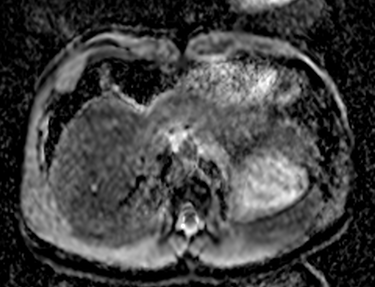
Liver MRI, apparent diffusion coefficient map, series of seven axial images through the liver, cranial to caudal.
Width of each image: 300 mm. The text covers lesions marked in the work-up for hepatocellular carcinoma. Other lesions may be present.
(1/7)
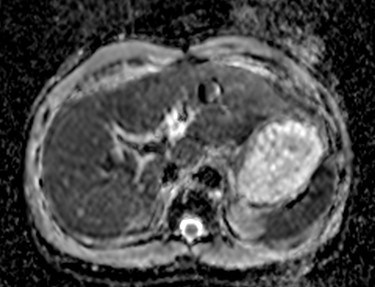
(2/7) An observation of 14 mm in segment V is visible on the ADC map. An 18 mm observation in segment II is visible on the ADC map.
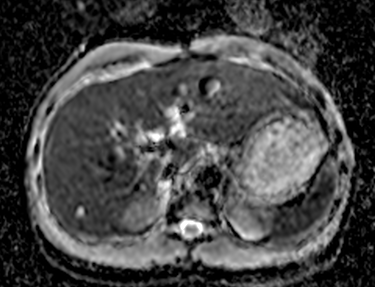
(3/7) The observation in segment V is seen again. An observation of 12 mm in segment II is visible on the ADC map. The 18 mm observation in segment II is seen again.
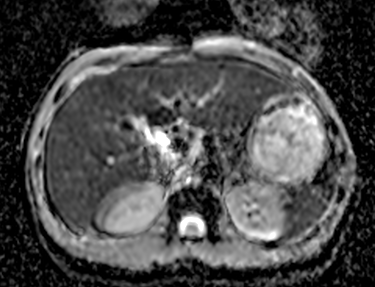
(4/7)
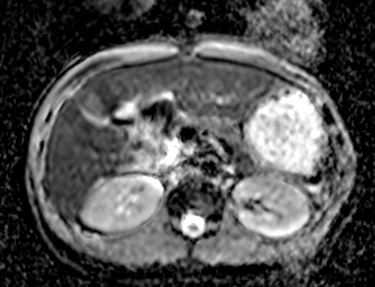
(5/7)
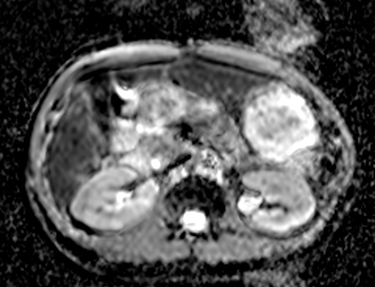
(6/7)
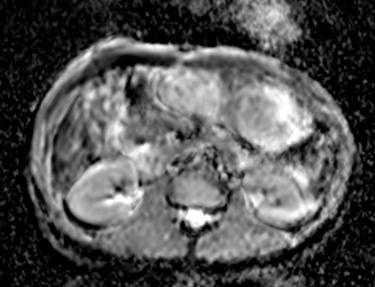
(7/7)
The observation of 10 mm in segment VII has no correlate on the ADC map. Marked on the whole exam (four): 18 mm segment II observation, LR-5, HCC by imaging; observation of 14 mm in segment V, LR-5, HCC by imaging; observation of 10 mm in segment VII, LR-5, HCC by imaging; observation of 12 mm in segment II, LR-5, HCC by imaging. Recorded pattern: multiple tumors; Barcelona criteria: beyond early stage. Known cirrhosis. Background liver as recorded for the exam: mild cirrhotic distortion.